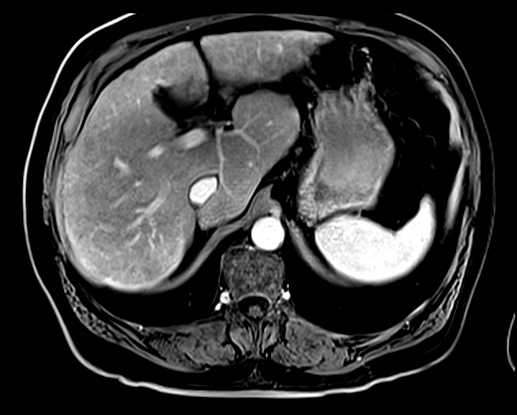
Hepatic MRI, axial image.
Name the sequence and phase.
Portal venous phase T1 with fat suppression.
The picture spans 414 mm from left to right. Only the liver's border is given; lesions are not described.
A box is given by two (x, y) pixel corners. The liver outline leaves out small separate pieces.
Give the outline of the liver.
The liver lies within (64, 43)-(296, 289). Another part of it: (204, 29)-(329, 81).